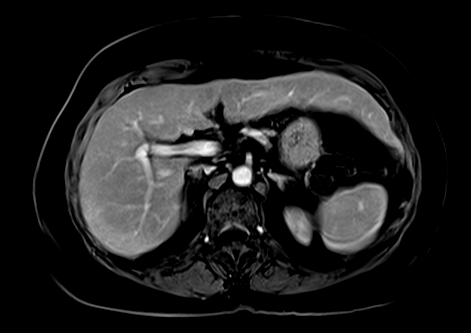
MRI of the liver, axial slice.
Fat-suppressed T1, portal venous phase.
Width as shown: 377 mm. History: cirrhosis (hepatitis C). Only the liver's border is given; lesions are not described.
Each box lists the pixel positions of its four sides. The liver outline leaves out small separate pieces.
Bounding box of the liver: left=81, top=75, right=401, bottom=252.